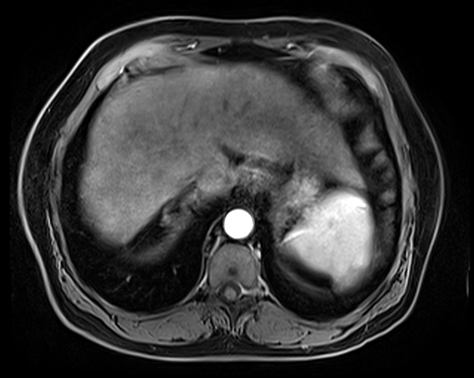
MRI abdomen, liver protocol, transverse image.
Fat-suppressed T1, arterial phase.
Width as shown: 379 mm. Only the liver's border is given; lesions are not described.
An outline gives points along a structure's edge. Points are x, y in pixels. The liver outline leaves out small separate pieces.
The liver's border passes through (233, 71) (251, 71) (255, 74) (269, 78) (293, 96) (304, 101) (340, 141) (353, 163) (361, 184) (349, 180) (318, 164) (281, 158) (261, 150) (241, 147) (233, 141) (225, 138) (213, 137) (211, 141) (212, 144) (224, 157) (230, 168) (232, 178) (228, 183) (221, 187) (203, 187) (198, 183) (200, 175) (192, 175) (171, 190) (128, 234) (126, 238) (117, 239) (108, 236) (100, 228) (93, 214) (93, 209) (86, 189) (86, 178) (93, 157) (93, 138) (101, 118) (121, 98) (128, 96) (140, 87) (161, 81) (174, 81) (181, 80) (183, 78) (196, 77) (198, 75) (221, 74).